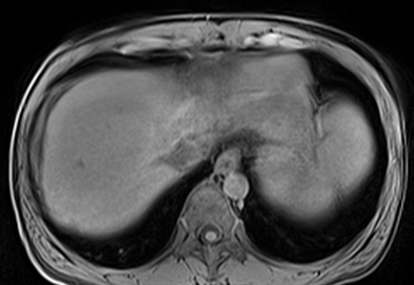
MRI of the liver with extracellular contrast, nine matched axial images.
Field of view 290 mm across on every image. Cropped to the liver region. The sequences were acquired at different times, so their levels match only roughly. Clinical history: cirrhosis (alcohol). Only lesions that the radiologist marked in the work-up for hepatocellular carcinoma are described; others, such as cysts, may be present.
Image 1: Fat-suppressed T1 before contrast.
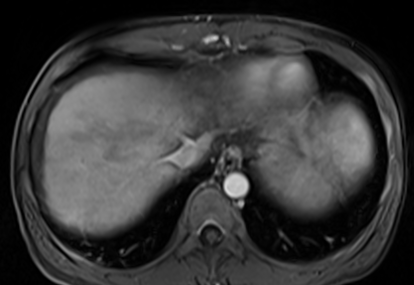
Image 2: Fat-suppressed T1, early after contrast.
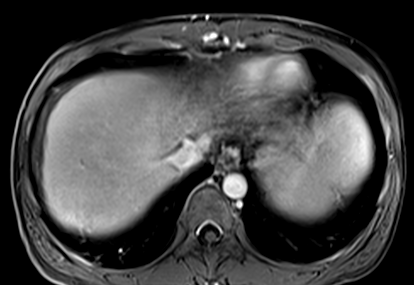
Image 3: T1 fat-sat after contrast, portal venous phase.
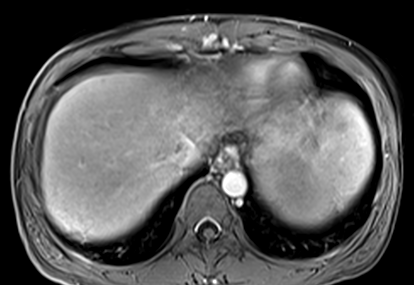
Image 4: Delayed phase T1 with fat suppression.
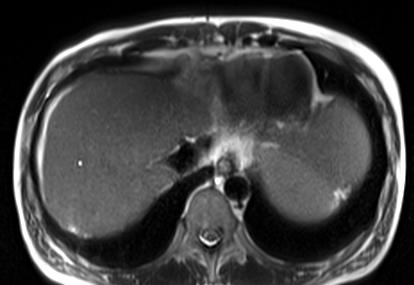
Image 5: Single-shot T2 without fat suppression.
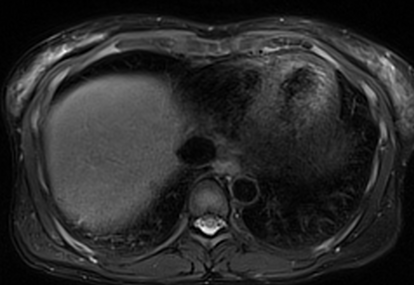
Image 6: T2 with fat suppression.
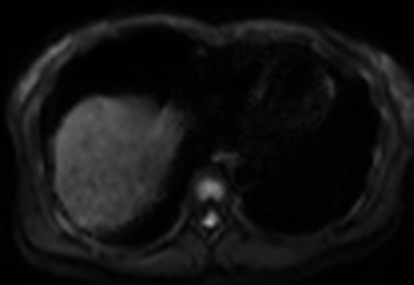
Image 7: DWI at low b-value (b = 40 s/mm²).
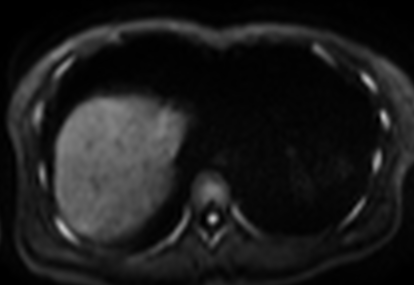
Image 8: Diffusion-weighted, high b-value (b = 800).
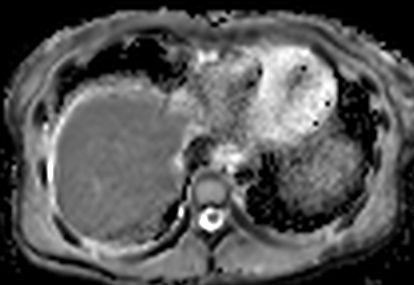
Image 9: ADC map.
No HCC was found on this exam.